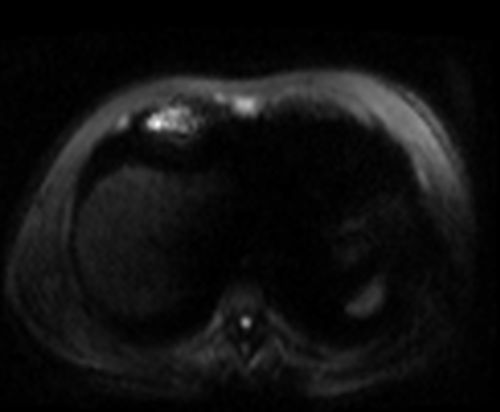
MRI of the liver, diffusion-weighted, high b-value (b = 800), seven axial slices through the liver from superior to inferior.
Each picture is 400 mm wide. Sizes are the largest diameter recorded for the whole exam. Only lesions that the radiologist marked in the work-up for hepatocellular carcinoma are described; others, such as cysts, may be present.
Image 1
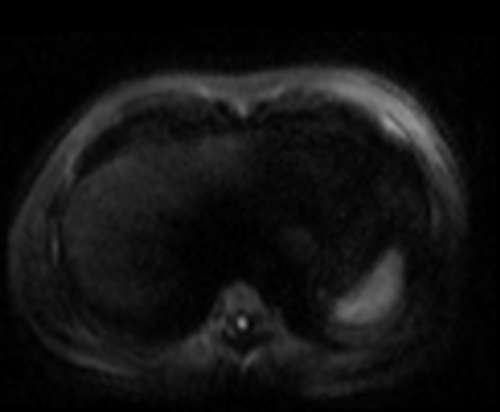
Image 2: An observation of 28 mm in segment II is much brighter than the liver on high b-value diffusion.
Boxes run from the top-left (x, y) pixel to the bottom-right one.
Bounding box of the observation in segment II: (287, 228) to (311, 244).
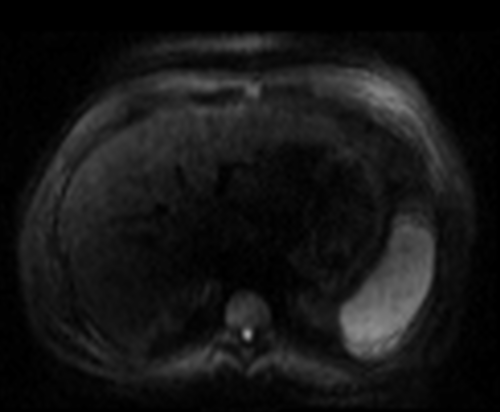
Image 3
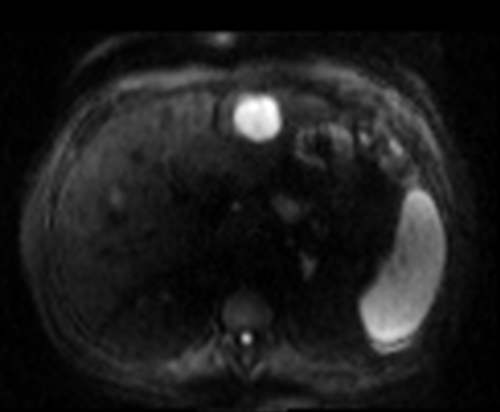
Image 4: A 42 mm segment III observation is much brighter than the liver on high b-value diffusion. Bounding box of the observation in segment III: (234, 93) to (282, 141).
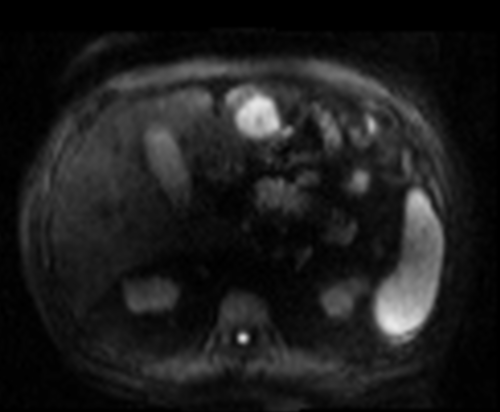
Image 5: The observation in segment III is seen again. Bounding box of the observation in segment III: (234, 97) to (278, 137).
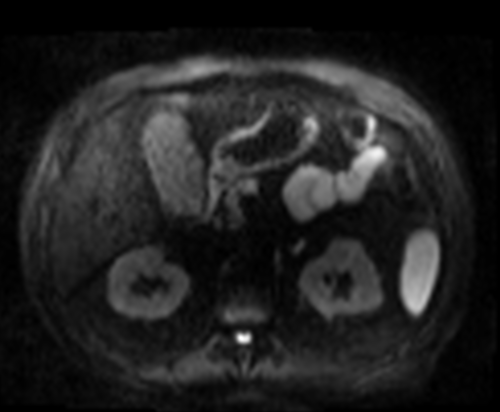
Image 6
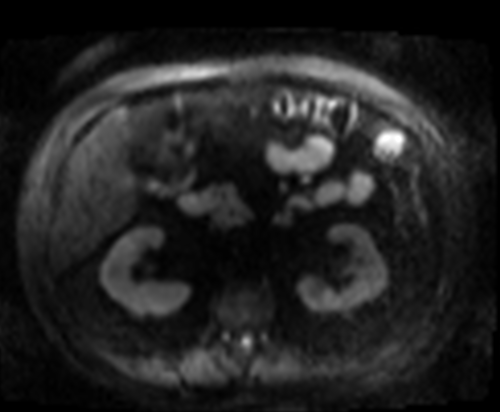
Image 7
Description: The 17 mm observation in segment VIII has no correlate on high b-value diffusion.
IMPRESSION: Three lesions marked on this exam: 42 mm segment III observation, LR-5, HCC by imaging; 17 mm observation in segment VIII, LR-3, presumed dysplastic nodule; observation of 28 mm in segment II, LR-5, HCC by imaging. Recorded pattern: multiple tumors; Barcelona criteria: beyond early stage. Background: cirrhosis. The radiologist recorded mild cirrhotic distortion.